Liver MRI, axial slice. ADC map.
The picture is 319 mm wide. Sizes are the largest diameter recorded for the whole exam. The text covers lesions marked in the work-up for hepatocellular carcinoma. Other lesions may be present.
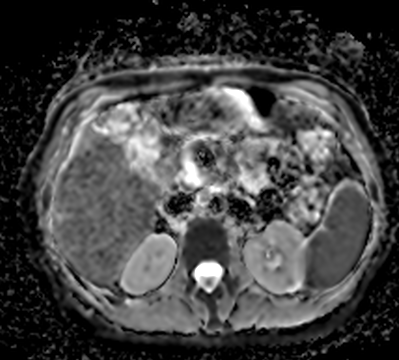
No HCC was found on this exam. The liver is cirrhotic.